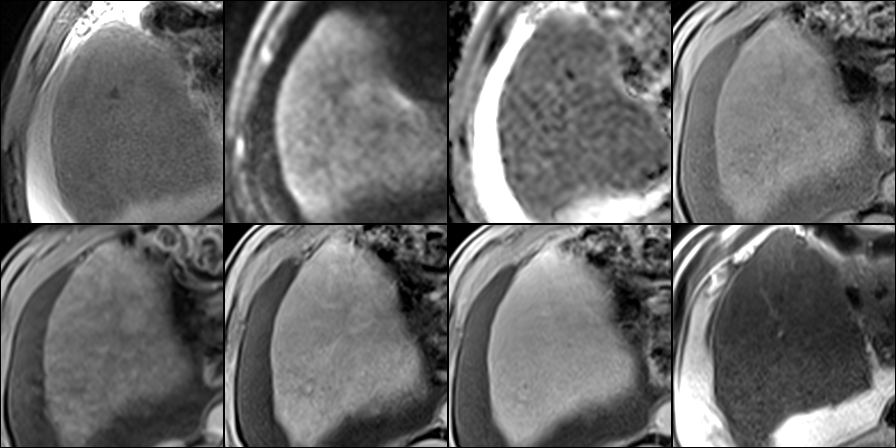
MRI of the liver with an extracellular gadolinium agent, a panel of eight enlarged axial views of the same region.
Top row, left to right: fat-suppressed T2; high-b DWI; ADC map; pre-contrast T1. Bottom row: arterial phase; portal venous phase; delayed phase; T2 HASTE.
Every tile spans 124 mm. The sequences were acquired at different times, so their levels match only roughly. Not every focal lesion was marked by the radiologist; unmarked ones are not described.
Description: An 18 mm segment V observation is seen. It is mildly hyperintense on high b-value diffusion. It is mildly hyperintense on pre-contrast T1. It is hyperintense in the arterial phase. It has nearly the same signal as the liver in the portal venous phase. It washes out in the delayed phase. It cannot be told from the liver on T2 or on the ADC map. The radiologist also recorded an enhancing capsule. It is cut away from its widest part on these views.
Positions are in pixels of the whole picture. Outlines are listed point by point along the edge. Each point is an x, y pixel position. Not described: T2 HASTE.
On the arterial phase tile, the outline of the observation runs through (134, 309) (140, 310) (145, 315) (145, 322) (137, 331) (125, 332) (124, 323) (127, 313).
Impression: 18 mm observation in segment V. LI-RADS category LR-5 (definitely HCC). HCC by imaging criteria.